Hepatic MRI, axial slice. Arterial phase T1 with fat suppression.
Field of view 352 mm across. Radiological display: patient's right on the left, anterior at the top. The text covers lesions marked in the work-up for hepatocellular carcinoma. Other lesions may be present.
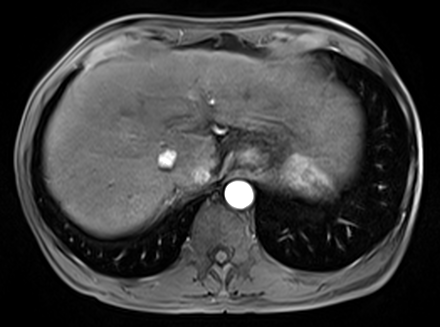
Description: 1.7 cm segment 1 lesion. It is hyperenhancing in the arterial phase.
Impression: With all sequences, the radiologist's category is LR-5 (definitely HCC). Diagnosed as hepatocellular carcinoma on imaging.